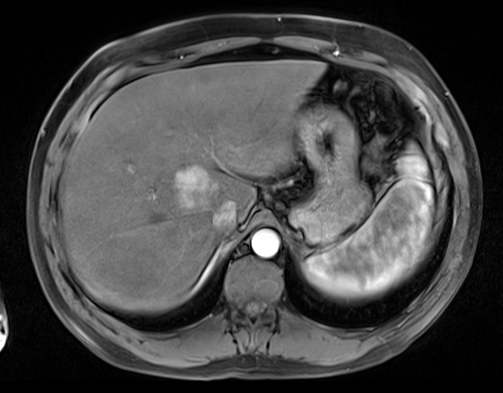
MRI of the liver, axial slice.
Fat-suppressed T1, arterial phase.
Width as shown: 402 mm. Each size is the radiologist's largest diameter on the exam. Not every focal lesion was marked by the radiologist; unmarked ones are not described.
Description: Observation of 70 mm in segment 1. It enhances more than the liver in the arterial phase. It is cut away from its widest part here.
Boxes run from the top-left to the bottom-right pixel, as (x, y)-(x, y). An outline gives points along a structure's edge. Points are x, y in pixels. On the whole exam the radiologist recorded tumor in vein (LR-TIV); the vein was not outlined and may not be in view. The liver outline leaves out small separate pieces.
The observation lies within (176, 166)-(218, 214).
Liver outline: (252, 65) (318, 65) (320, 67) (311, 80) (297, 95) (290, 111) (286, 129) (286, 163) (283, 168) (271, 176) (263, 178) (251, 177) (246, 173) (234, 170) (230, 167) (224, 167) (221, 170) (221, 173) (228, 178) (252, 187) (253, 194) (249, 199) (244, 212) (240, 216) (239, 202) (234, 197) (223, 199) (214, 208) (209, 217) (209, 224) (218, 237) (187, 282) (172, 295) (153, 303) (121, 303) (111, 299) (96, 289) (93, 285) (86, 283) (71, 260) (66, 241) (63, 219) (65, 185) (77, 157) (80, 145) (92, 128) (92, 125) (99, 113) (111, 100) (121, 93) (142, 82) (154, 78) (171, 77) (193, 72) (242, 68) (244, 66).